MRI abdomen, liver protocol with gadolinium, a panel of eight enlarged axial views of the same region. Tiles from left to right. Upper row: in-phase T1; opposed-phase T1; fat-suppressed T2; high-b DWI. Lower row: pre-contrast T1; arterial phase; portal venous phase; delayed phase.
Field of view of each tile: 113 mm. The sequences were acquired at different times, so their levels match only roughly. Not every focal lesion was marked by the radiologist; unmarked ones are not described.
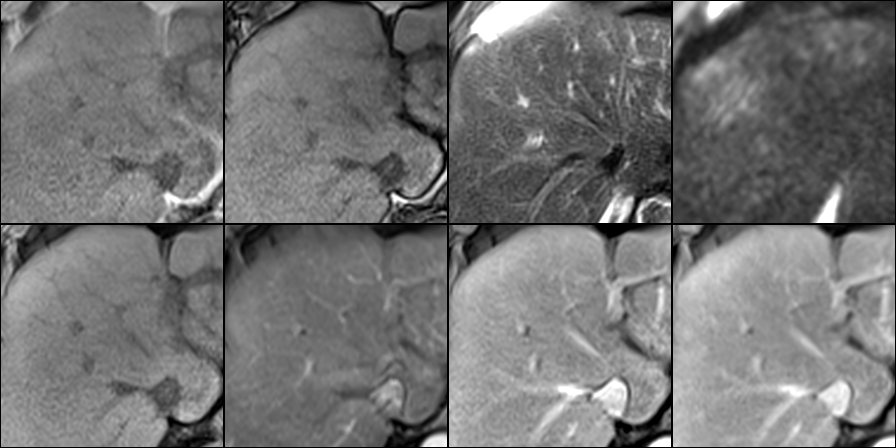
- Impression: No HCC was found on this exam. Known cirrhosis.